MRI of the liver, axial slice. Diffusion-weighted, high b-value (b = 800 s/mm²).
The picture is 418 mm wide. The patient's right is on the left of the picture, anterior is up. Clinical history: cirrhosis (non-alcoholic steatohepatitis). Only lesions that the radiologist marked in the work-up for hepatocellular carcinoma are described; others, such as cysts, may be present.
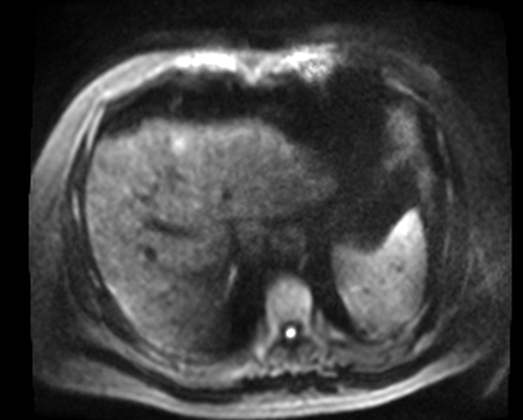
Findings: This image shows a lesion in segment 2. It is brighter than the liver on high b-value diffusion. This slice passes off its center.
Conclusion: Reading of the full exam: LR-4 (probably HCC). The radiologist's working diagnosis was a dysplastic nodule.